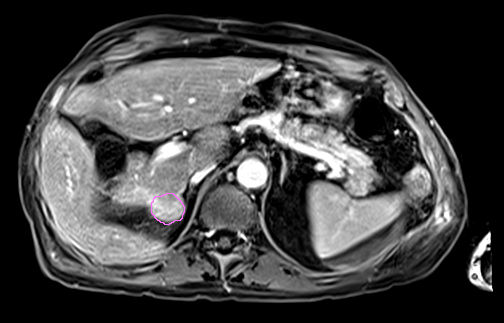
MRI abdomen, liver protocol, transverse image.
Fat-suppressed T1, portal venous phase.
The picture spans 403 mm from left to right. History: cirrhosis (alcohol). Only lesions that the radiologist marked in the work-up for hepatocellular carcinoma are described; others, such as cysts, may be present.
An observation of 3.5 cm in segment VII is seen. It is brighter than the liver in the portal venous phase. This slice passes off its center. An enhancing capsule in the portal venous phase was recorded for this lesion. Washout in the portal venous phase was recorded for this lesion but is not obvious on this image.
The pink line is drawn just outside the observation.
Reading of the full exam: LR-5 (definitely HCC). Tissue diagnosis: well differentiated HCC.